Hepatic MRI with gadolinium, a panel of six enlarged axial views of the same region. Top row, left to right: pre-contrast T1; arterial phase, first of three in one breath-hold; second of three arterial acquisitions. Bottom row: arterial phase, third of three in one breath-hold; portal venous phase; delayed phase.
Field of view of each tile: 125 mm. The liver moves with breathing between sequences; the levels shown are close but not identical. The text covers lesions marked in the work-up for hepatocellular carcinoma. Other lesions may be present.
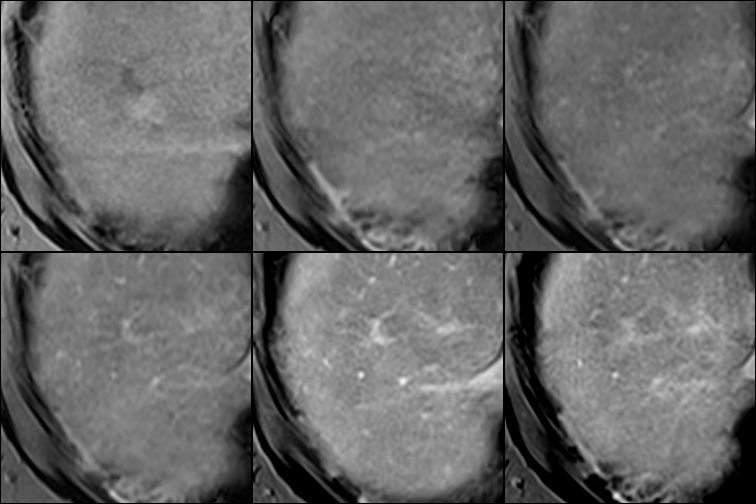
Findings: A 26 mm segment 8 observation is seen. It is brighter than the liver on pre-contrast T1. It is about isointense to the liver in the arterial phase. It shows no washout in the portal venous phase and shows no capsule. It cannot be told from the liver in the delayed phase. The radiologist also recorded arterial phase hyperenhancement, which is hard to see on these views. It is cut away from its widest part on these views.
Impression: 26 mm observation in segment 8. Major LI-RADS features recorded: arterial phase hyperenhancement. LR-3 (intermediate probability of malignancy). The major features alone would give LR-4; the radiologist chose one step lower. Recorded as a presumed dysplastic nodule; not diagnosed as HCC.